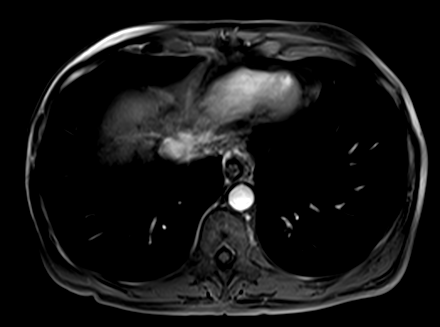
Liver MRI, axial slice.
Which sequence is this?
Portal venous phase T1 with fat suppression.
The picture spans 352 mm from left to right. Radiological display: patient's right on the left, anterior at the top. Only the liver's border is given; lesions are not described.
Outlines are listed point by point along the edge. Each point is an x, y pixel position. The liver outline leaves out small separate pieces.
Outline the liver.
Liver outline: 200,71 201,74 197,81 195,97 202,119 202,133 191,141 169,148 163,148 159,152 153,153 143,160 138,160 133,163 117,162 113,157 107,135 109,131 109,123 116,106 131,92 148,89 157,85 173,84 182,80 190,80 193,79.